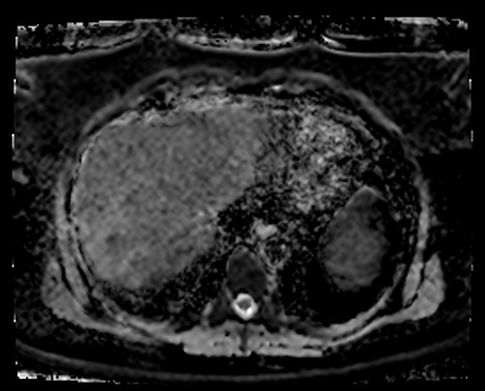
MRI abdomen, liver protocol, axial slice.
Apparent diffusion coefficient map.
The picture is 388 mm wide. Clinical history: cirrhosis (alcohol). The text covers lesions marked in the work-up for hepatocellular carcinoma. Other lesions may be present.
{"impression": "This patient had no HCC."}